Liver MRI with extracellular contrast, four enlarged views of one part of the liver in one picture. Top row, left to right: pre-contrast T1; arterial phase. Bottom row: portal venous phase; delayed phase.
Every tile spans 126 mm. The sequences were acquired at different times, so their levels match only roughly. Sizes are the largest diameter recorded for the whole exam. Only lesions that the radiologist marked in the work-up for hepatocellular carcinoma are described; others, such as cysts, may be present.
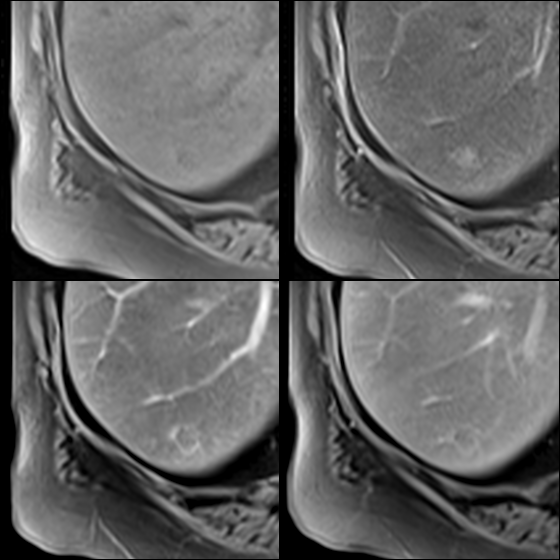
Description: This image shows a 16 mm segment 7 observation. It is about isointense to the liver on pre-contrast T1. It enhances more than the liver in the arterial phase. It has nearly the same signal as the liver in the portal venous phase and is bordered by an enhancing capsule. It is about isointense to the liver in the delayed phase. Washout was recorded for this lesion and is subtle at most on these views.
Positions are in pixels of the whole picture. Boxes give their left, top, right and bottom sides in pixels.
On the portal venous phase tile, the observation lies within left=173, top=427, right=198, bottom=454.
IMPRESSION: Observation of 16 mm in segment 7. Major LI-RADS features recorded: arterial phase hyperenhancement, washout and an enhancing capsule. Further features on the exam: fat in the lesion. LR-5, definitely HCC. HCC by imaging criteria.